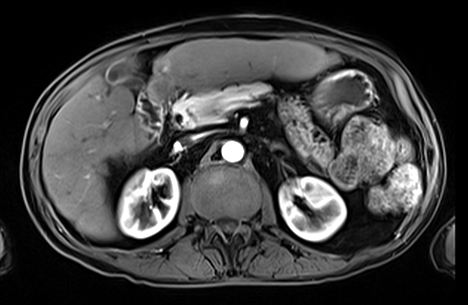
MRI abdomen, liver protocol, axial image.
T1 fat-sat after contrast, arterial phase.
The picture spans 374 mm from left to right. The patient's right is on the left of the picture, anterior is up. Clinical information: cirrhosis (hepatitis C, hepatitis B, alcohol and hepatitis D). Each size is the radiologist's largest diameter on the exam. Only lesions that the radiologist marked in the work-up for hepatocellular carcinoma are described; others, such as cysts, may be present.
Reading: There is an observation of 26 mm in segment 3. It enhances slightly more than the liver in the arterial phase. This image shows a 12 mm observation in segment 3. It shows arterial phase hyperenhancement.
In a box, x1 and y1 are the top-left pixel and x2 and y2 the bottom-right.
Bounding box of the 26 mm observation in segment 3: x1=146 y1=74 x2=174 y2=101. The 12 mm observation in segment 3 lies within x1=161 y1=59 x2=169 y2=70.
Impression: Whole exam. The 26 mm observation in segment 3: LR-5, biopsy-proven HCC. The 12 mm observation in segment 3: LR-4, presumed dysplastic nodule.